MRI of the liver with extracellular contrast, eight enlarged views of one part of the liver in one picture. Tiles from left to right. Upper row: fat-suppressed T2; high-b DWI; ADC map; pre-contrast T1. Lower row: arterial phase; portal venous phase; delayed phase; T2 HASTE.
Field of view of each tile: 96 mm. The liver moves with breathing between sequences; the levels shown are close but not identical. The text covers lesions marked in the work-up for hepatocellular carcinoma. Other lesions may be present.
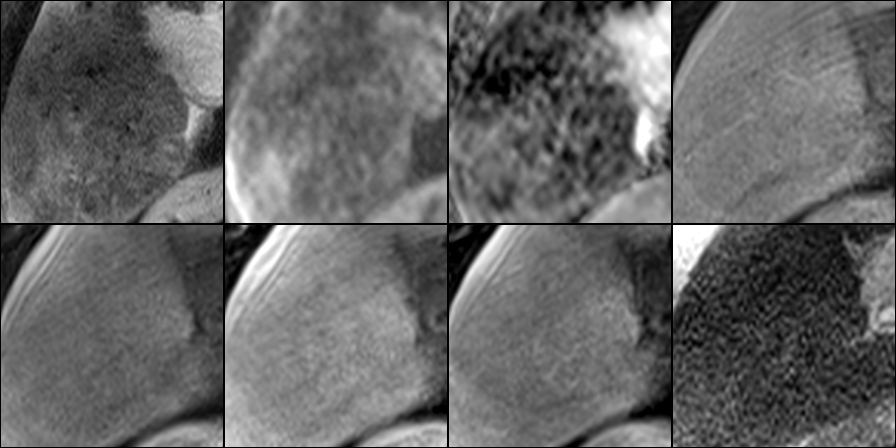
IMPRESSION: This patient had no HCC. The liver is cirrhotic.